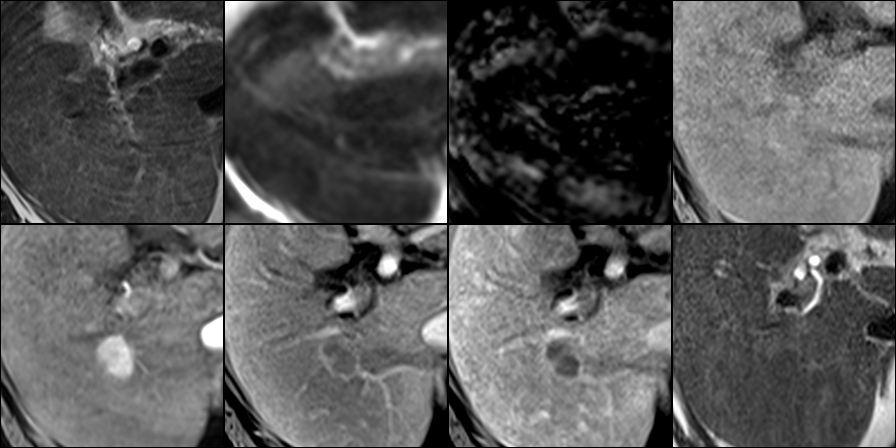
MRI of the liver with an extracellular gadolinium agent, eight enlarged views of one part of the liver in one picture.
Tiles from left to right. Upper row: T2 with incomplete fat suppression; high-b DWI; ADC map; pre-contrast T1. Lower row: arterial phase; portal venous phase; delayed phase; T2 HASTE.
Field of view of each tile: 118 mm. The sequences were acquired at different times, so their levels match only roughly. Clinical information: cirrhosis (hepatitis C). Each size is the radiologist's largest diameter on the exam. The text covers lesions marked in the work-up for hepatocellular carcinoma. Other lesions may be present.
FINDINGS: There is a 2.9 cm nodule in segment 7. It is hyperenhancing in the arterial phase. It is darker than the liver in the portal venous phase (washout) and is bordered by an enhancing capsule. It washes out in the delayed phase. It cannot be told from the liver on high b-value diffusion or on pre-contrast T1.
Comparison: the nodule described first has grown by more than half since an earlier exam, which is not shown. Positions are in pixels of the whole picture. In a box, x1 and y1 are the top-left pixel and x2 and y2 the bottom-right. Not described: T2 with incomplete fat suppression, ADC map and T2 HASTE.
Position of the nodule on the delayed phase tile: x1=546 y1=333 x2=581 y2=384.
IMPRESSION: 2.9 cm nodule in segment 7. LI-RADS category LR-5 (definitely HCC). HCC by imaging criteria.